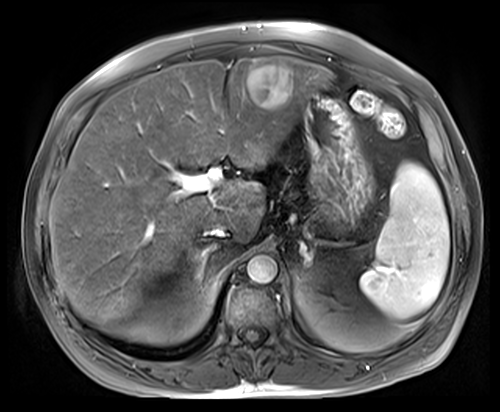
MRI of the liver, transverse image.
Arterial phase T1 with fat suppression.
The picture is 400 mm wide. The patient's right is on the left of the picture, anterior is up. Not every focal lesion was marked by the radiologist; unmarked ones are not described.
FINDINGS: This image shows a 42 mm segment 3 observation. It enhances more than the liver in the arterial phase.
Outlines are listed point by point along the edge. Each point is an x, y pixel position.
The outline of the observation runs through (269, 65) (277, 66) (287, 71) (287, 93) (284, 101) (274, 106) (263, 107) (257, 104) (249, 93) (248, 76) (254, 69).
Conclusion: On the whole exam it was read as LR-5, definitely HCC. HCC by imaging criteria.